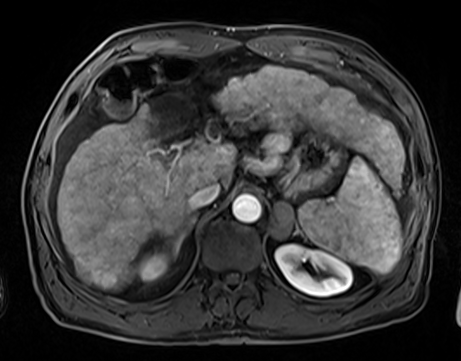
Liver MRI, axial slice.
Fat-suppressed T1, arterial phase.
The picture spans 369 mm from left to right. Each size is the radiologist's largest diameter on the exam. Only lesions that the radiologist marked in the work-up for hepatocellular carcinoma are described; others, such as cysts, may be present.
- Findings: This image shows a lesion of 1.6 cm in segment VII. It is brighter than the liver in the arterial phase.
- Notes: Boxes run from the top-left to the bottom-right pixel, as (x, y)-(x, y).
- Position: Position of the lesion: (101, 272)-(116, 289).